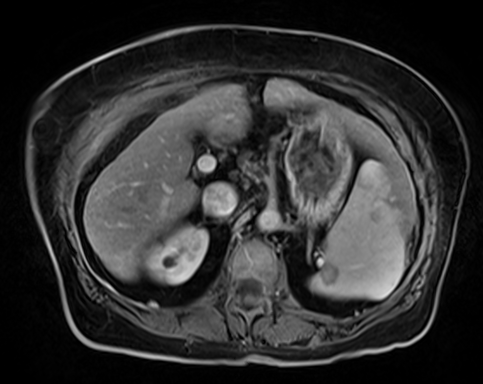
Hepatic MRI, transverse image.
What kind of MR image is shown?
Fat-suppressed T1, arterial phase.
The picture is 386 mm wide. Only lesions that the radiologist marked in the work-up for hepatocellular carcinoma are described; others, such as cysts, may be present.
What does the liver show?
4.4 cm mass in segment IV. It is about isointense to the liver in the arterial phase. This slice passes off its center. Arterial phase hyperenhancement was recorded for this lesion but is not obvious on this image.
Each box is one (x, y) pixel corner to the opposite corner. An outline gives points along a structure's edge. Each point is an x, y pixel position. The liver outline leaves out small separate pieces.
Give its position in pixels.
The outline of the mass runs through 230,112 242,114 245,119 245,131 243,136 236,141 230,144 223,144 213,139 207,133 206,126 213,117 222,113.
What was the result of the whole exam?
On the whole exam it was read as LI-RADS LR-5. Diagnosed as hepatocellular carcinoma on imaging.
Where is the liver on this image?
Bounding box of the liver: (88, 87) to (247, 276). Another part of it: (266, 83) to (415, 228).